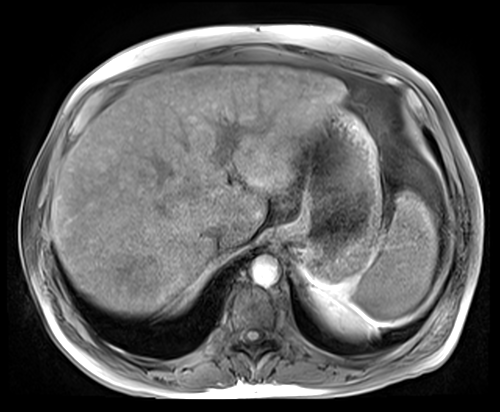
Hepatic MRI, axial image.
Pre-contrast T1 with fat suppression.
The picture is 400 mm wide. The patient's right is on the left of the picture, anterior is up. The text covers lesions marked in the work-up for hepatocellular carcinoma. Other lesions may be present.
{"findings": "This image shows a 17 mm nodule in segment 8. It has nearly the same signal as the liver on pre-contrast T1.",
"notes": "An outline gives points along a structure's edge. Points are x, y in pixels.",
"position": "The outline of the nodule runs through 123,176 131,177 133,180 134,185 129,189 121,187 120,179.", "impression": "Reading of the full exam: LR-3, intermediate probability of malignancy. Recorded as a presumed dysplastic nodule; not diagnosed as HCC."}